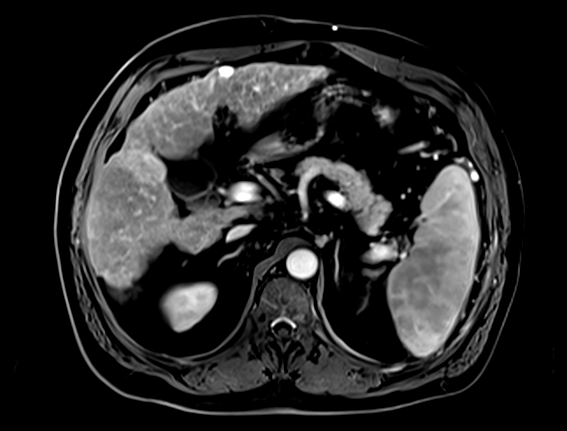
Liver MRI, transverse image.
Portal venous phase T1 with fat suppression.
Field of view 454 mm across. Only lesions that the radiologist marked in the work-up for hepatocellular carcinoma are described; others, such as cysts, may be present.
Description: There is a 48 mm segment V lesion. It is brighter than the liver in the portal venous phase. The radiologist also recorded an enhancing capsule in the portal venous phase. Washout in the portal venous phase was recorded for this lesion but is not obvious on this image.
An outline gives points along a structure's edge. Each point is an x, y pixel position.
The outline of the lesion runs through 128,149 143,149 149,154 159,158 164,163 164,175 162,179 156,183 150,183 148,181 137,178 123,163 123,152.